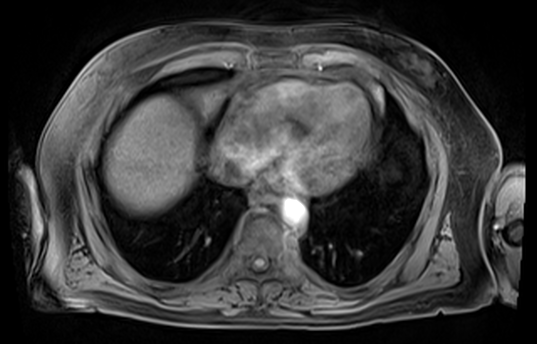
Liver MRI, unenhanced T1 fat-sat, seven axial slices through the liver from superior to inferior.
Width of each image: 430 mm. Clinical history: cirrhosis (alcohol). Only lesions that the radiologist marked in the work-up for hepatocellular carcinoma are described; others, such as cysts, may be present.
1.
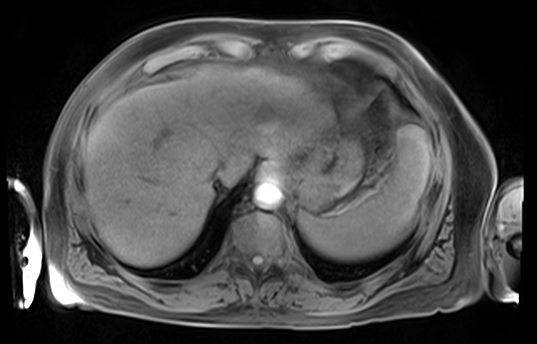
2.
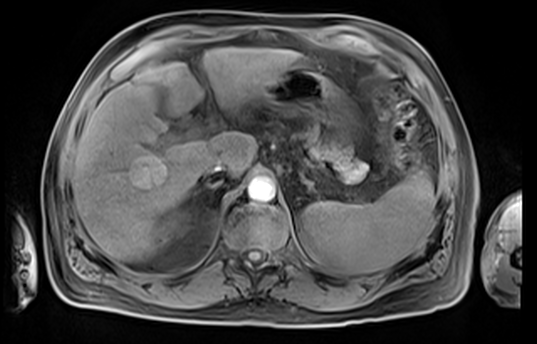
3. A mass of 3.4 cm in segment 5 is brighter than the liver on pre-contrast T1.
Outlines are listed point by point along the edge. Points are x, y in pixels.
The outline of the mass runs through 141,156 156,156 165,166 167,175 160,187 138,189 131,182 129,178 129,167 131,165 131,161.
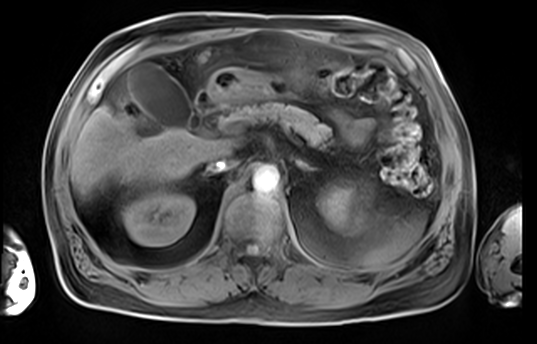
4.
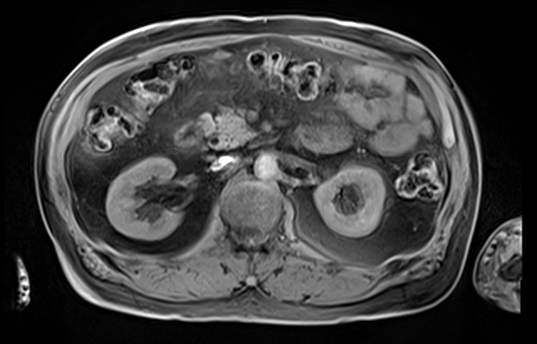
5.
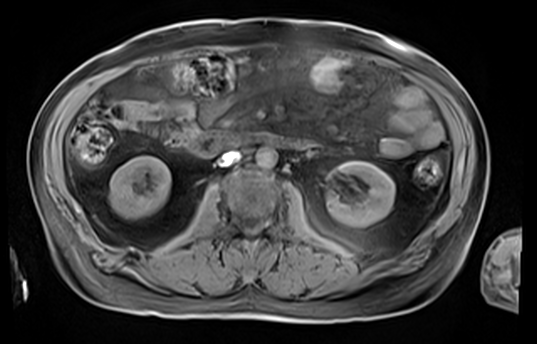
6.
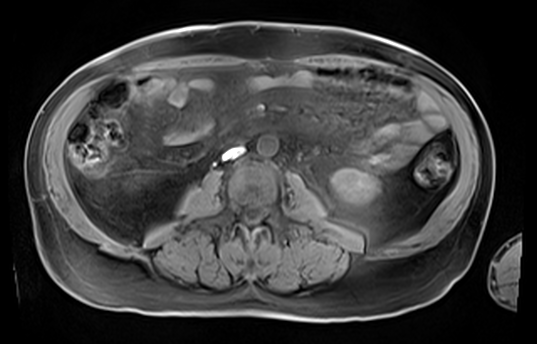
7.
Impression: One lesion marked on this exam: 3.4 cm segment 5 mass, LR-5, biopsy-proven HCC. Recorded pattern: single tumor; Barcelona criteria: early stage. The radiologist recorded moderate cirrhotic distortion.